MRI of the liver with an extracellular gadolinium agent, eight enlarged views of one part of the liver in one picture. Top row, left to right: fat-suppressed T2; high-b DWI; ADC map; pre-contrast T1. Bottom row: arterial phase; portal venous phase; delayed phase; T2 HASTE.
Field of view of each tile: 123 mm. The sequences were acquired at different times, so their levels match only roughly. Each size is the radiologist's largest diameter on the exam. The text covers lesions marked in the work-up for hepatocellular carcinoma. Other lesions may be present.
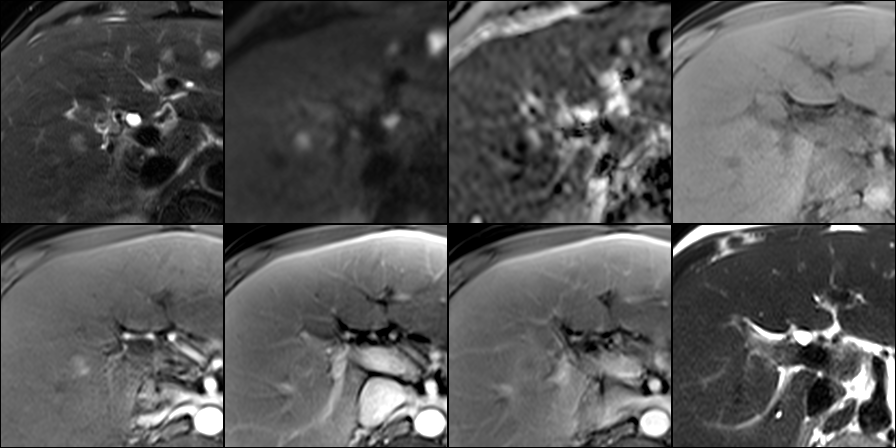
{"findings": "There is a lesion of 1.4 cm in segment 5. It is hyperintense on T2. It is hyperintense on high b-value diffusion. It is visible on the ADC map. It is about isointense to the liver on pre-contrast T1. It shows arterial phase hyperenhancement. It shows subtle washout in the portal venous phase and has no enhancing capsule. It washes out in the delayed phase.",
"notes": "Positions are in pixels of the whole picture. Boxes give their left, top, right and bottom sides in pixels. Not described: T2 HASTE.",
"position": "On the ADC map tile, the lesion in segment 5 lies within left=516, top=128, right=540, bottom=154.", "impression": "Lesion of 1.4 cm in segment 5. Major LI-RADS features recorded: arterial phase hyperenhancement and washout. LI-RADS LR-5. Diagnosed as hepatocellular carcinoma on imaging. Another marked finding is a 1.8 cm lesion in segment 2 (LR-5, HCC by imaging). Another marked finding is a lesion of 1.2 cm in segment 2 (LR-5, HCC by imaging)."}